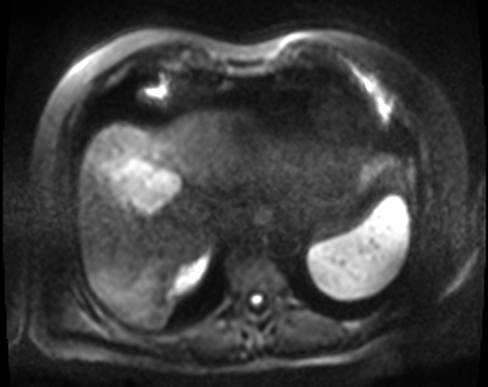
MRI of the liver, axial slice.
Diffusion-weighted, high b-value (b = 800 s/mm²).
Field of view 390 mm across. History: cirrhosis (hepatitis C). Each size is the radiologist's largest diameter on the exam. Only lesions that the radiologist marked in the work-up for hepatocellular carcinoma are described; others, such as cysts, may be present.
FINDINGS: There is a 70 mm segment 8 lesion. It is brighter than the liver on high b-value diffusion. This slice passes off its center.
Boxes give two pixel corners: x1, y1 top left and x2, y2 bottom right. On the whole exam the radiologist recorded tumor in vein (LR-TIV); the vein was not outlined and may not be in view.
The lesion lies within x1=111 y1=157 x2=179 y2=210.